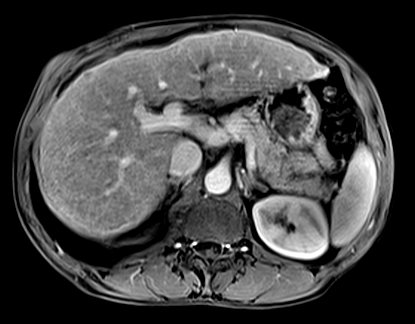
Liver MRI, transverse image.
T1 fat-sat after contrast, delayed phase.
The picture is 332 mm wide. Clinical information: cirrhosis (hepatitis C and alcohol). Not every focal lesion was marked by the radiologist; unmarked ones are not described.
Observation of 11 mm in segment V. It has nearly the same signal as the liver in the delayed phase and is bordered by an enhancing capsule. Washout in the delayed phase was recorded for this lesion and is subtle at most on this image.
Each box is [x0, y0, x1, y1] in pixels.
The observation lies within [83, 71, 92, 80]. On the whole exam it was read as LI-RADS category LR-5 (definitely HCC). Diagnosed as hepatocellular carcinoma on imaging.